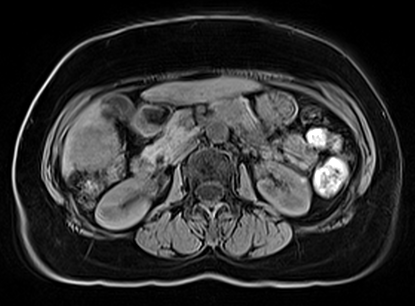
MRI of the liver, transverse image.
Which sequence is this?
Pre-contrast T1 with fat suppression.
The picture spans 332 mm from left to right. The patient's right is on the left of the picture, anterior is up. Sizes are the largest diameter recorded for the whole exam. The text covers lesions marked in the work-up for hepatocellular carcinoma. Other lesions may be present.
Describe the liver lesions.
There is a 4.7 cm segment 5 mass. It is darker than the liver on pre-contrast T1.
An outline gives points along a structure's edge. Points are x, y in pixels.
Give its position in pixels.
The outline of the mass runs through 93,126 108,127 117,134 116,151 108,159 95,166 78,165 71,159 72,138 78,131 86,127.
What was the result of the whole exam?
With all sequences, the radiologist's category is LI-RADS category LR-5 (definitely HCC). Tissue diagnosis: well differentiated HCC.